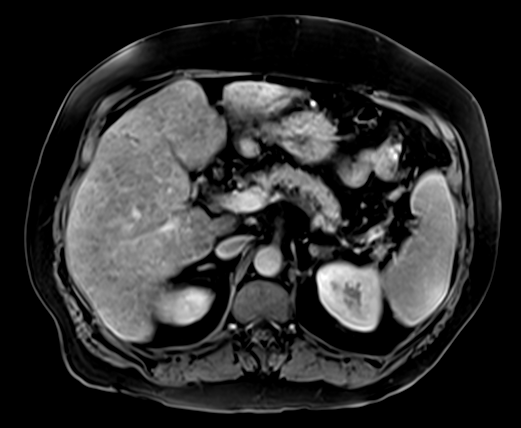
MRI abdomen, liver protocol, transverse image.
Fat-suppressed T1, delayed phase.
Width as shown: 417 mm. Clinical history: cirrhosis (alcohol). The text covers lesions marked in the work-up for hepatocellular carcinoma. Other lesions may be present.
This image shows a nodule of 2.5 cm in segment 3. It can be seen in the delayed phase. It is cut away from its widest part here. On the whole exam it was read as LI-RADS LR-5. Diagnosed as hepatocellular carcinoma on imaging.